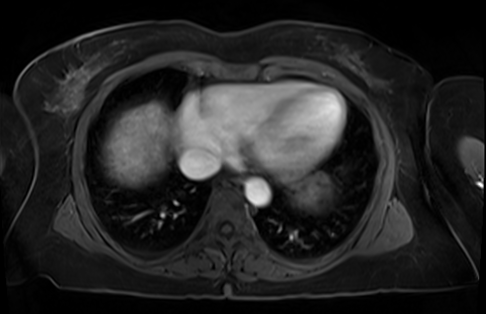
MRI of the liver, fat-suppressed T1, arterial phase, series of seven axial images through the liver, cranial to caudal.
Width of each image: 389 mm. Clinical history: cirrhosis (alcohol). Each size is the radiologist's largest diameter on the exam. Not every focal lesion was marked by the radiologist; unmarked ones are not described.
Image 1 of 7
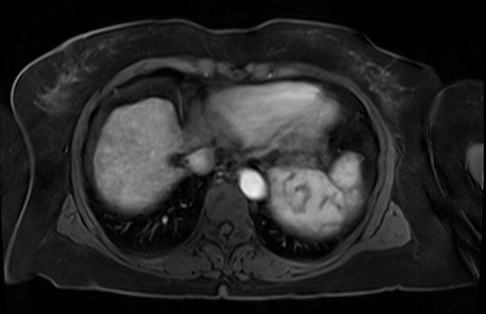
Image 2 of 7
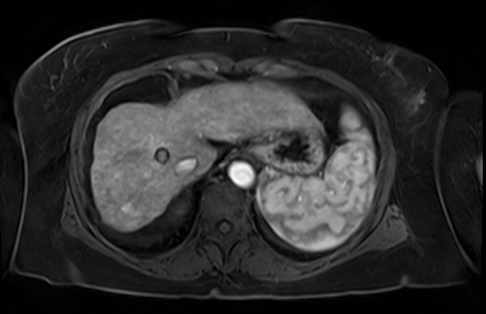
Image 3 of 7: An 11 mm nodule in segment 8 shows arterial phase hyperenhancement.
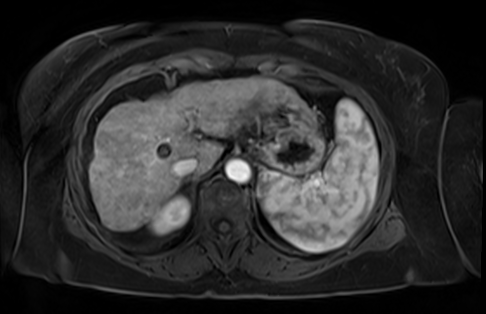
Image 4 of 7
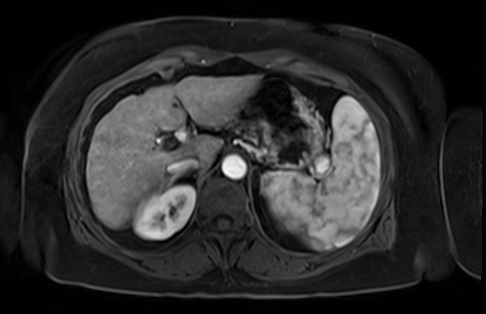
Image 5 of 7
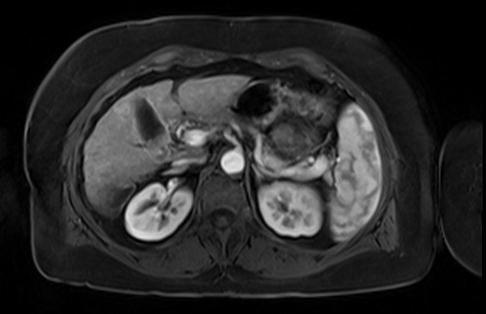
Image 6 of 7: A 13 mm segment 5 nodule is hyperenhancing in the arterial phase.
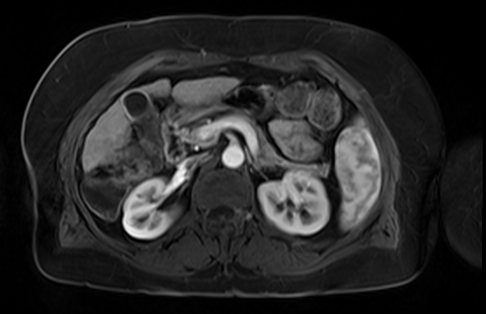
Image 7 of 7
- Impression: Marked on the whole exam (two): 11 mm nodule in segment 8, LR-3, presumed dysplastic nodule; nodule of 13 mm in segment 5, LR-4, biopsy-proven HCC. Single tumor, very early stage by the Barcelona criteria. Background liver as recorded for the exam: extensive cirrhotic distortion and a nodular contour.